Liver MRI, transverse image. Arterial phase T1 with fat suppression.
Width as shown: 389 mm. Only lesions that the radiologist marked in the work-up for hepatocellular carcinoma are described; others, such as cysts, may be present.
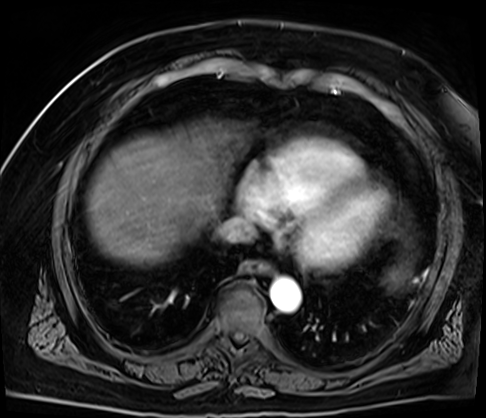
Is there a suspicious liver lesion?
No HCC was found on this exam. Chronic liver disease without cirrhosis.
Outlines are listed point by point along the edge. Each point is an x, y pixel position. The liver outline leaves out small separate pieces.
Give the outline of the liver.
The liver's border passes through 200,123 241,125 247,127 253,134 251,148 236,165 229,180 226,198 208,226 195,239 167,259 156,264 129,264 118,261 108,255 100,247 92,234 88,218 89,190 91,181 99,165 116,146 127,138 141,134 170,131 190,124.